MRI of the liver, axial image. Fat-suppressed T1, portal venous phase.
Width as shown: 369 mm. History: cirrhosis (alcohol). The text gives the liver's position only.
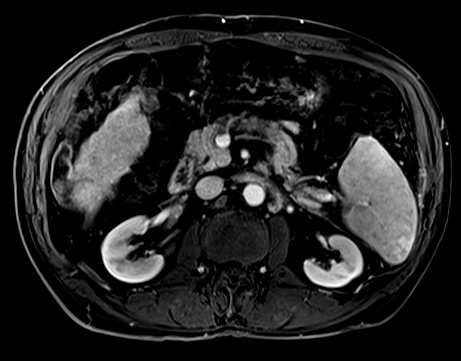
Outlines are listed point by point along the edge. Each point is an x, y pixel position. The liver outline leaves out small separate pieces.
The outline of the liver runs through (136, 96) (138, 97) (138, 114) (147, 126) (146, 140) (140, 151) (119, 176) (110, 193) (107, 193) (97, 206) (89, 212) (84, 209) (75, 197) (78, 184) (80, 182) (80, 178) (75, 173) (75, 168) (89, 139) (98, 131) (107, 118) (126, 100).